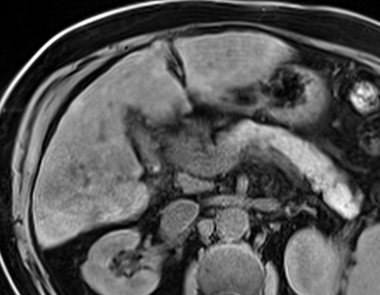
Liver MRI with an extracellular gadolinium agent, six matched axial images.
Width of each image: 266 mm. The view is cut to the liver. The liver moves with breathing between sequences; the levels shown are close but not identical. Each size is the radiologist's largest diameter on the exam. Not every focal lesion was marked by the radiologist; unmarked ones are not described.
1. Unenhanced T1 fat-sat. The lesion of 63 mm in segments V, VI, VII and VIII has no correlate on pre-contrast T1.
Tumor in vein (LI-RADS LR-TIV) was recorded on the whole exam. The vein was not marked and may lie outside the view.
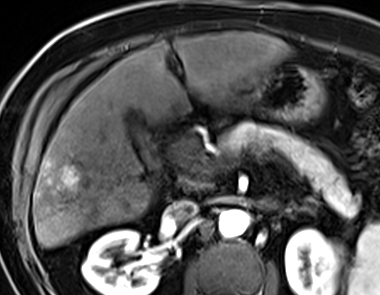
2. Fat-suppressed T1, arterial phase. The lesion is hyperenhancing in the arterial phase.
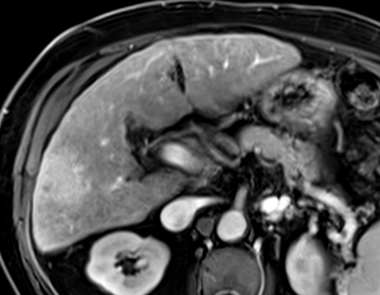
3. T1 fat-sat after contrast, portal venous phase. The lesion remains hyperintense to the liver in the portal venous phase without washout and has no enhancing capsule.
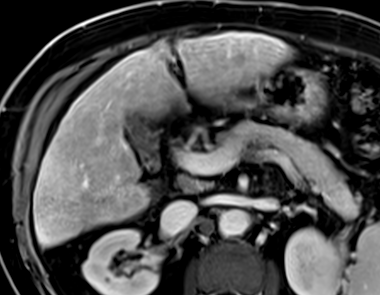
4. Delayed phase T1 with fat suppression. The lesion remains hyperintense to the liver in the delayed phase without washout.
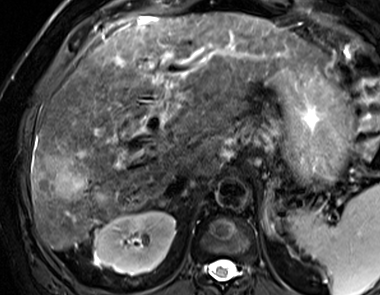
5. T2 with fat suppression. The lesion has high signal on T2.
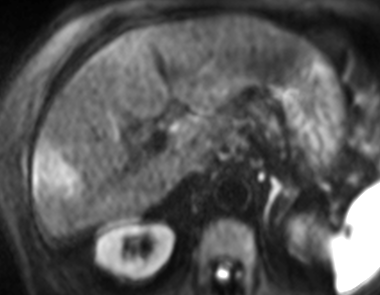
6. Diffusion-weighted, high b-value (b = 600). The lesion is brighter than the liver on high b-value diffusion.
Description: It is cut away from its widest part on these views.
Summary: 63 mm lesion in segments V, VI, VII and VIII. Also recorded: mosaic architecture. Biopsy showed hepatocellular carcinoma.